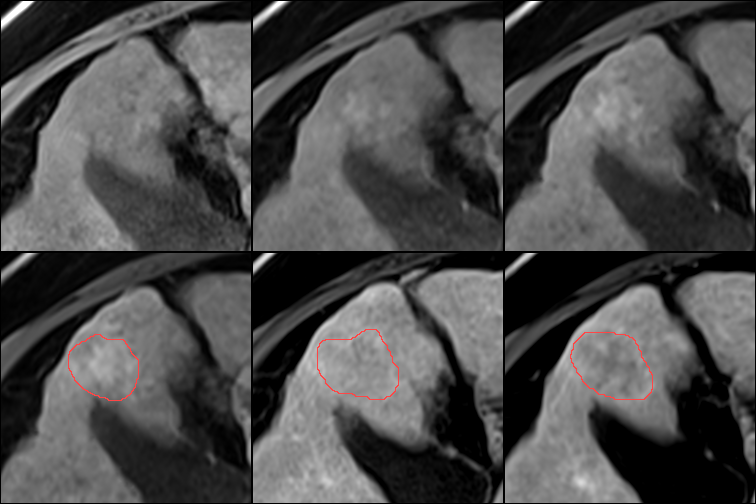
MRI of the liver with extracellular contrast, six enlarged views of one part of the liver in one picture.
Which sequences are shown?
Top row, left to right: pre-contrast T1; arterial phase, first of three in one breath-hold; second of three arterial acquisitions. Bottom row: third of three arterial acquisitions; portal venous phase; delayed phase.
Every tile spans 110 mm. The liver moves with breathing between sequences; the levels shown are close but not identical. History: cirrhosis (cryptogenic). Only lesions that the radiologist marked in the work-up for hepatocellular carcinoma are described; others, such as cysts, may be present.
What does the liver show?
A 45 mm observation in segment 4 is seen. It is hyperenhancing in the arterial phase. It is about isointense to the liver in the portal venous phase. It washes out in the delayed phase. It cannot be told from the liver on pre-contrast T1.
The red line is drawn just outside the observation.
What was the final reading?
Observation of 45 mm in segment 4. Major LI-RADS features recorded: arterial phase hyperenhancement and washout. LI-RADS LR-5. HCC by imaging criteria.